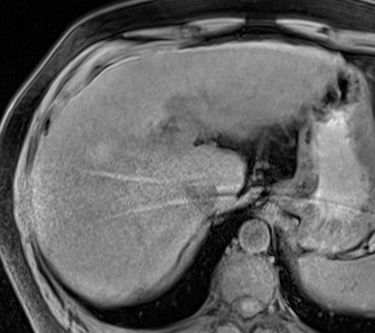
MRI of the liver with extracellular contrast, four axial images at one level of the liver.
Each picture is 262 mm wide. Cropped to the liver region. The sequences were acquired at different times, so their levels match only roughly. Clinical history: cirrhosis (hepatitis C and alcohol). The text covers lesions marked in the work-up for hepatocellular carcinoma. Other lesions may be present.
Image 1: Fat-suppressed T1 before contrast. A segment 8 nodule has nearly the same signal as the liver on pre-contrast T1.
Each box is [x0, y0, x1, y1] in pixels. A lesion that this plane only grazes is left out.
Position of the nodule: [72, 142, 107, 177].
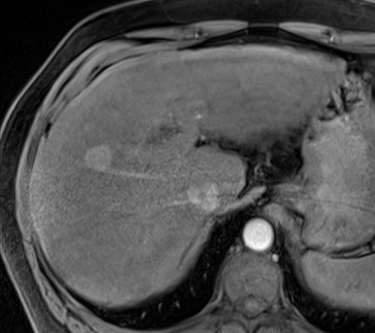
Image 2: T1 fat-sat after contrast, arterial phase. The nodule enhances more than the liver in the arterial phase. Position of the nodule: [78, 146, 112, 173].
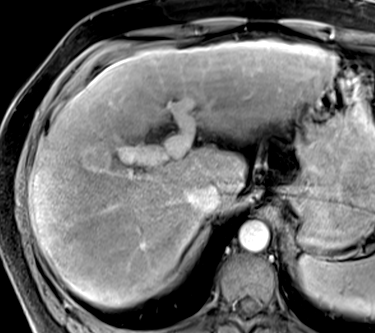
Image 3: T1 fat-sat after contrast, portal venous phase. The nodule is about isointense to the liver in the portal venous phase. Bounding box of the nodule: [75, 147, 110, 174].
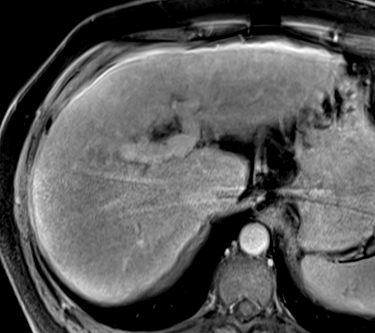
Image 4: Delayed phase T1 with fat suppression. The nodule is darker than the liver in the delayed phase (washout). Bounding box of the nodule: [73, 150, 108, 177].
FINDINGS: An enhancing capsule was recorded for this lesion.
IMPRESSION: Nodule in segment 8. Major features: arterial phase hyperenhancement, washout and an enhancing capsule. LR-5 (definitely HCC). HCC by imaging criteria.